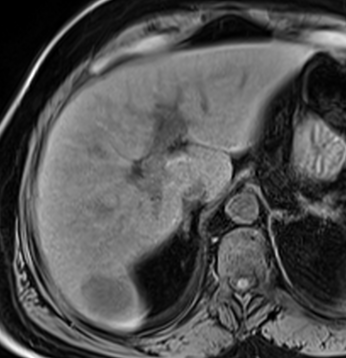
MRI abdomen, liver protocol with an extracellular gadolinium agent, four axial images at one level of the liver.
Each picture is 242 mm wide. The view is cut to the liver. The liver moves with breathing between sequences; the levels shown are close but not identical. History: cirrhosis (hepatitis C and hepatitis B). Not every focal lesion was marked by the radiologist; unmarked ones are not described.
(1/4) Pre-contrast T1 with fat suppression. A 50 mm lesion in segments 6 and 7 has low signal on pre-contrast T1.
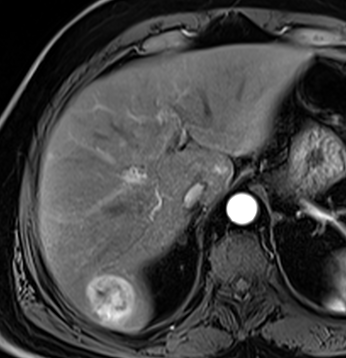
(2/4) T1 fat-sat after contrast, arterial phase. The lesion in segments 6 and 7 is hyperenhancing in the arterial phase.
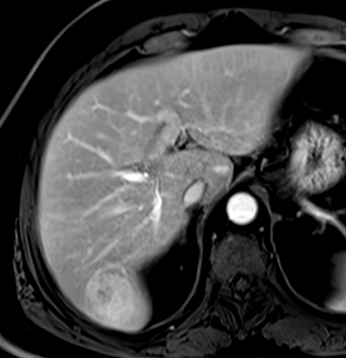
(3/4) Fat-suppressed T1, portal venous phase. The lesion in segments 6 and 7 remains hyperintense to the liver in the portal venous phase without washout.
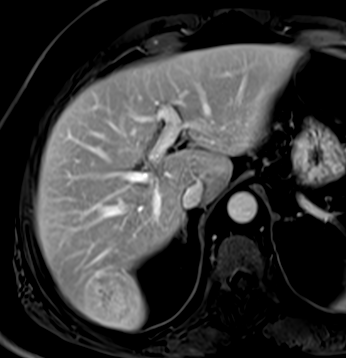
(4/4) Fat-suppressed T1, delayed phase. The lesion in segments 6 and 7 remains hyperintense to the liver in the delayed phase without washout.
FINDINGS: An enhancing capsule was recorded for this lesion.
Impression: Lesion of 50 mm in segments 6 and 7. Further features on the exam: necrosis. LR-5, definitely HCC. HCC by imaging criteria. A further lesion of 14 mm in segment 1 is also in view (LR-5, HCC by imaging).